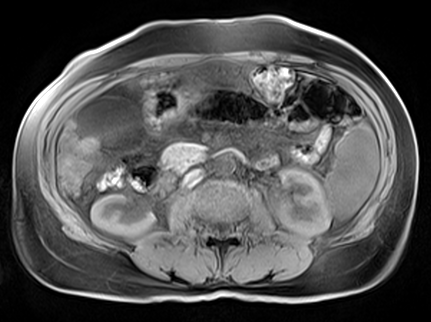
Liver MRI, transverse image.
Unenhanced T1 fat-sat.
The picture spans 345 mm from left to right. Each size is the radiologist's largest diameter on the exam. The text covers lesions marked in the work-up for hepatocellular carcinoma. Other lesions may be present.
FINDINGS: There is an 18 mm lesion in segment VI. It can be seen on pre-contrast T1.
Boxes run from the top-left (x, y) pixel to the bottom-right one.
The lesion lies within (83, 139) to (98, 152).
Conclusion: Reading of the full exam: LI-RADS LR-5. Diagnosed as hepatocellular carcinoma on imaging.